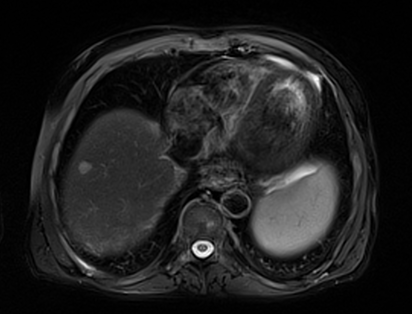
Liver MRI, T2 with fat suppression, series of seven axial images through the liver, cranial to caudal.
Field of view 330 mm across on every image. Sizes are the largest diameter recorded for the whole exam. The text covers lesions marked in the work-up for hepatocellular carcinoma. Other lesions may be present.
Image 1 of 7: An observation of 12 mm in segment 7 is brighter than the liver on T2.
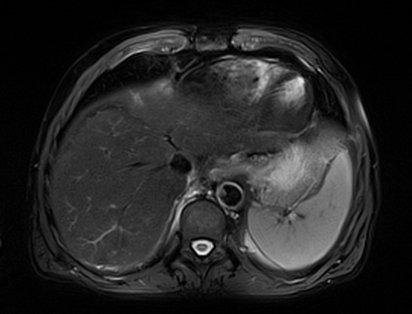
Image 2 of 7
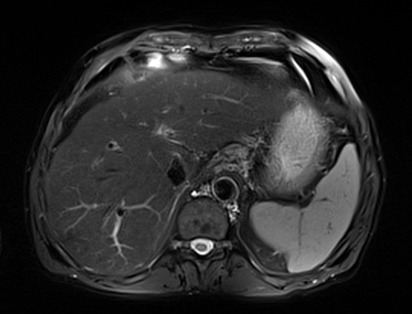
Image 3 of 7
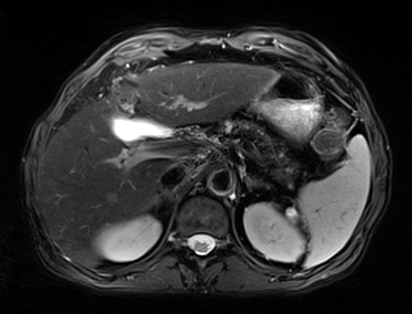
Image 4 of 7: A 10 mm segment 6 observation is brighter than the liver on T2.
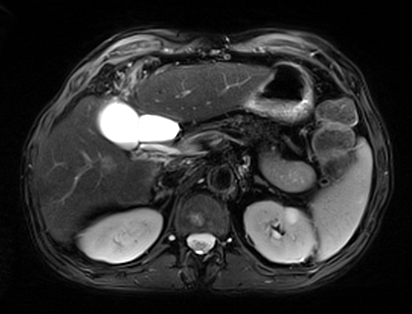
Image 5 of 7: A 15 mm observation in segment 5 is brighter than the liver on T2.
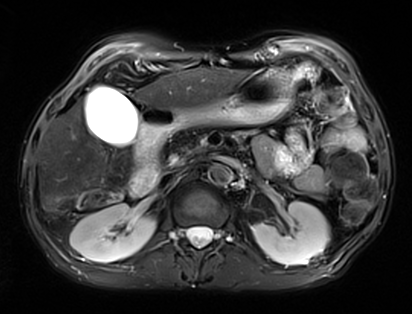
Image 6 of 7
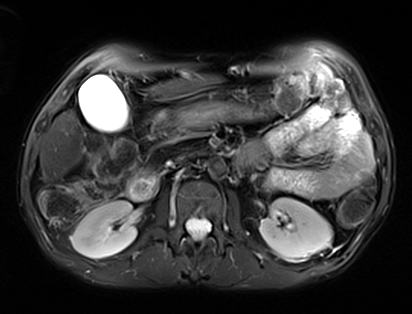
Image 7 of 7
{"impression": "Three lesions marked on this exam: 10 mm segment 6 observation, LR-4, presumed dysplastic nodule; observation of 12 mm in segment 7, LR-4, presumed dysplastic nodule; observation of 15 mm in segment 5, LR-4, biopsy-proven HCC. Multiple tumors, early stage by the Barcelona criteria. Known cirrhosis. The radiologist recorded mild cirrhotic distortion and varices as a sign of portal hypertension."}